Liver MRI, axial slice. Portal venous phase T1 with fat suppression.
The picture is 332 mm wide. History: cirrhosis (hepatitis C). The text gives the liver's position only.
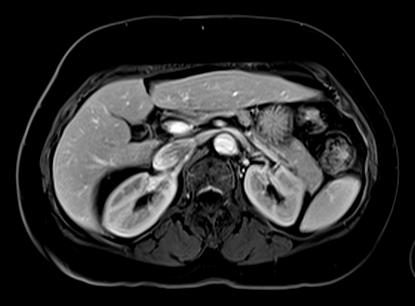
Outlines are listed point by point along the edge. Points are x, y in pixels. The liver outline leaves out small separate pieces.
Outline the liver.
Liver outline: (201, 71) (263, 71) (295, 81) (306, 87) (310, 95) (306, 98) (291, 101) (266, 102) (239, 111) (172, 111) (163, 108) (159, 104) (151, 104) (143, 117) (135, 117) (129, 120) (128, 133) (136, 153) (114, 169) (101, 187) (104, 224) (98, 228) (83, 224) (65, 206) (56, 191) (55, 175) (53, 173) (53, 148) (59, 130) (67, 116) (87, 96) (110, 85) (131, 78) (143, 82) (197, 74).